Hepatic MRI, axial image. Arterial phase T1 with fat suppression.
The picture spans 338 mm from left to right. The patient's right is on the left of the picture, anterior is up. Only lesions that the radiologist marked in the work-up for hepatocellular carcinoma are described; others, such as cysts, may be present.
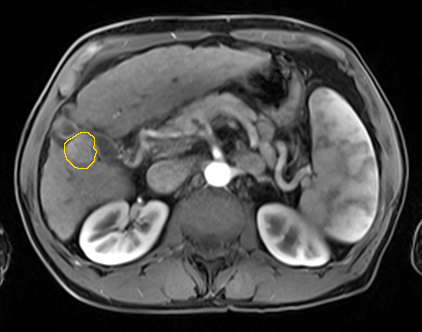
FINDINGS: 29 mm segment 5 lesion. It enhances more than the liver in the arterial phase.
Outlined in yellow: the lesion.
IMPRESSION: Reading of the full exam: LI-RADS category LR-5 (definitely HCC). Tissue diagnosis: well differentiated HCC.